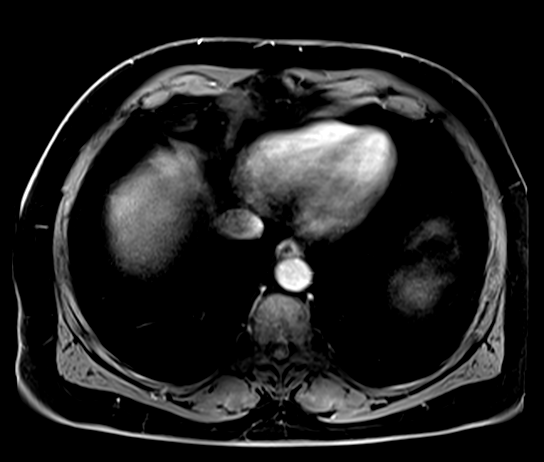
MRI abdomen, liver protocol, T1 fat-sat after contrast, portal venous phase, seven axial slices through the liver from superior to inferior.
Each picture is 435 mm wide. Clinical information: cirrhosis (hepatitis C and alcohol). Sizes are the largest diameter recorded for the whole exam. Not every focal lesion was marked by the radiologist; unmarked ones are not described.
Image 1
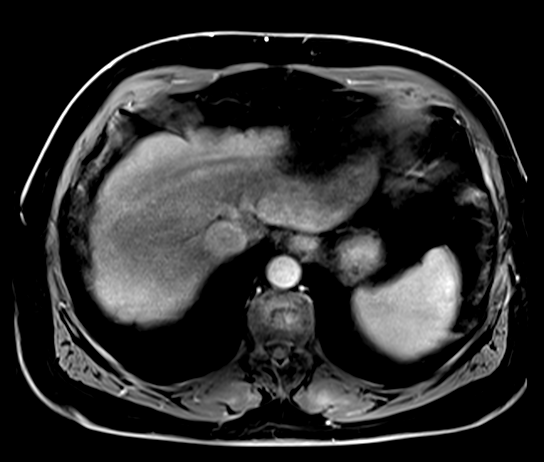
Image 2
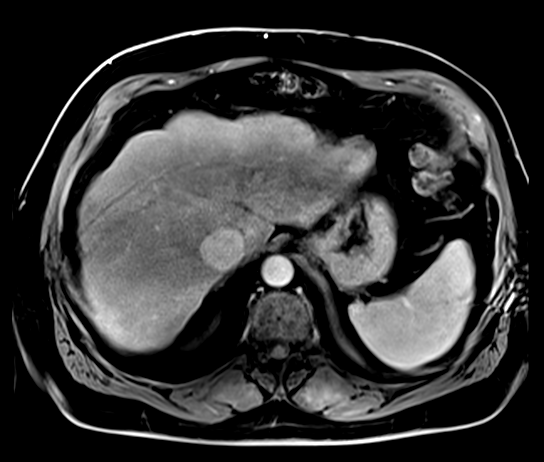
Image 3
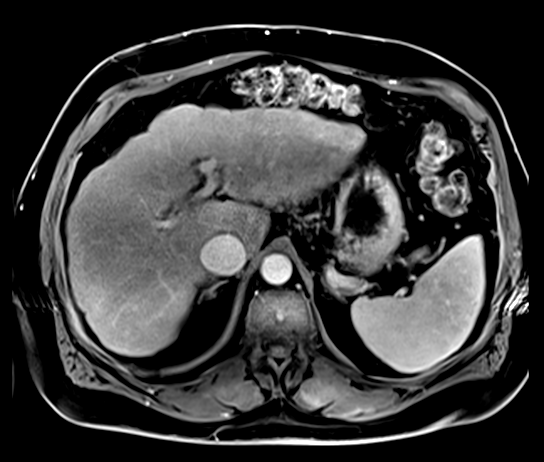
Image 4
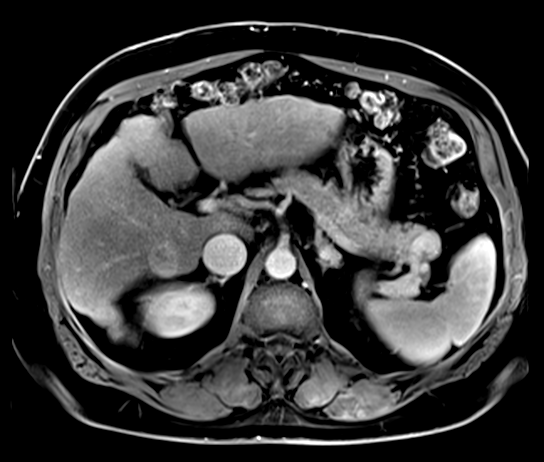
Image 5: A lesion of 3.2 cm in segment 6 remains hyperintense to the liver in the portal venous phase without washout and has a non-enhancing capsule.
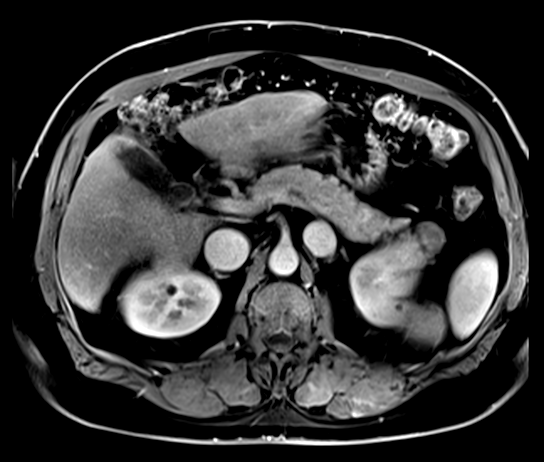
Image 6
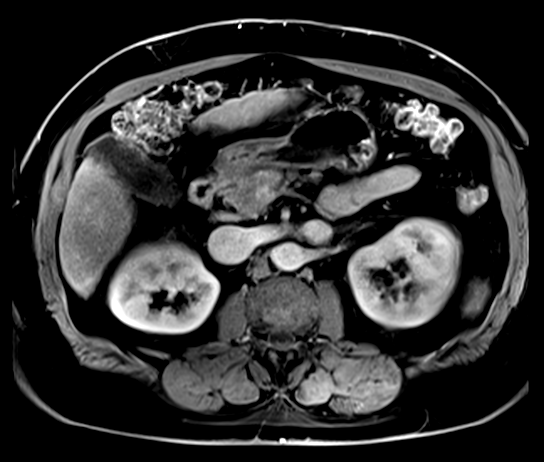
Image 7
- Impression: One lesion marked on this exam: 3.2 cm lesion in segment 6, LR-5, HCC by imaging. Recorded pattern: single tumor; Barcelona criteria: early stage. Background liver as recorded for the exam: moderate cirrhotic distortion.